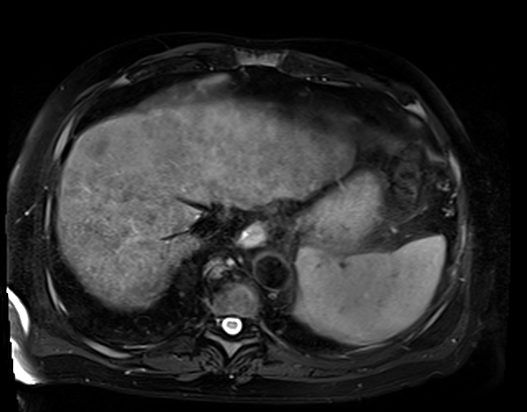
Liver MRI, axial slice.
T2 fat-sat.
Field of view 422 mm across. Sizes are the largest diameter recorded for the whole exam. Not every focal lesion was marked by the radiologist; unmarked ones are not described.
{"impression": "No hepatocellular carcinoma was diagnosed in this patient. Background: cirrhosis."}